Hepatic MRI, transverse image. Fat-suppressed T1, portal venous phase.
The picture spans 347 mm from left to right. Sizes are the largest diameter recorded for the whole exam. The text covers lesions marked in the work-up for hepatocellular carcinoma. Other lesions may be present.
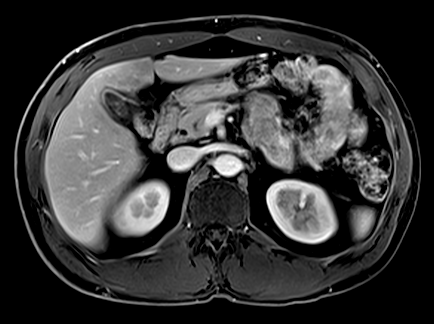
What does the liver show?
This patient had no HCC. Chronic liver disease without cirrhosis.
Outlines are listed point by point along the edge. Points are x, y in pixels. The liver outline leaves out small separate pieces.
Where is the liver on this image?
Liver outline: 142,59 148,59 150,62 154,63 161,62 166,59 235,60 235,62 222,70 197,74 191,77 184,77 182,79 163,76 153,67 151,69 150,80 133,89 124,89 119,86 106,85 98,92 97,100 104,116 114,127 123,130 134,140 135,154 140,165 132,175 130,175 113,191 105,204 102,216 102,242 97,244 87,243 73,233 65,224 50,188 49,151 53,136 59,124 60,117 74,97 86,84 86,81 106,68.